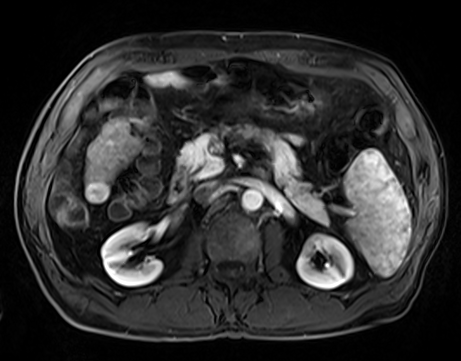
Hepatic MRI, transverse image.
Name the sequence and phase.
T1 fat-sat after contrast, arterial phase.
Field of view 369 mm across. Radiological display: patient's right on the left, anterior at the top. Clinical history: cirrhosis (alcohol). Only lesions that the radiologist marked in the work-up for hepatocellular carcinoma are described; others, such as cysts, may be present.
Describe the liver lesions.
Lesion of 23 mm in segment VI. It enhances more than the liver in the arterial phase.
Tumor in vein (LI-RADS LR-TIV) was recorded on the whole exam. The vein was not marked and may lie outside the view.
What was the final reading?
Recorded diagnosis: HCC.